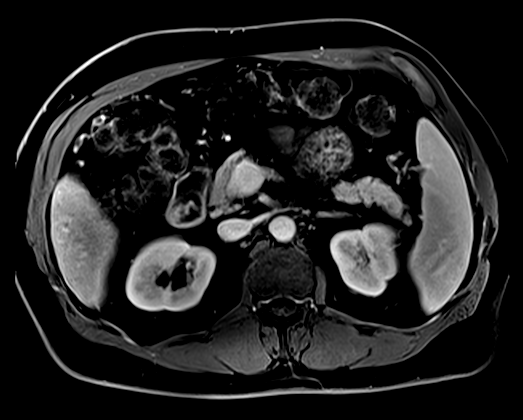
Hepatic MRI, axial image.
Fat-suppressed T1, delayed phase.
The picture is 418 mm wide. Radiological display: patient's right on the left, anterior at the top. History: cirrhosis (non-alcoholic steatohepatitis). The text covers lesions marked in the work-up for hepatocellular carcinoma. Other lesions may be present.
There is an 18 mm segment 5 lesion. It shows no washout in the delayed phase and has no enhancing capsule. This slice passes off its center. On the whole exam it was read as LR-4, probably HCC. The radiologist's working diagnosis was a dysplastic nodule.